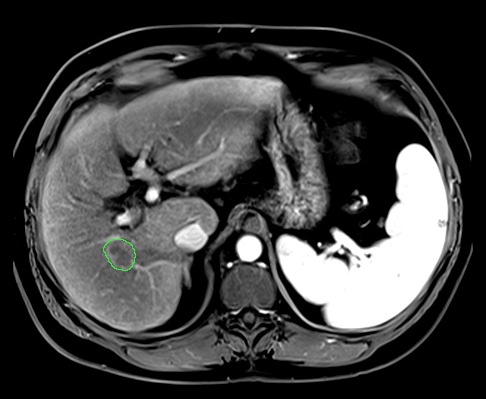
Liver MRI, axial image.
T1 fat-sat after contrast, portal venous phase.
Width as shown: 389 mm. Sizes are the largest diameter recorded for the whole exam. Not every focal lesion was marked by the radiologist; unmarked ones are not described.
A lesion of 29 mm in segment 7 is seen. It shows washout in the portal venous phase and is bordered by an enhancing capsule.
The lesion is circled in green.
On the whole exam it was read as LR-5 (definitely HCC). HCC by imaging criteria.